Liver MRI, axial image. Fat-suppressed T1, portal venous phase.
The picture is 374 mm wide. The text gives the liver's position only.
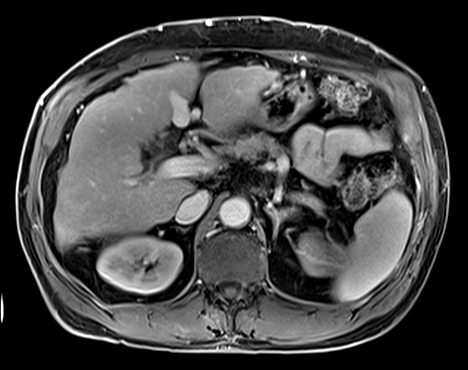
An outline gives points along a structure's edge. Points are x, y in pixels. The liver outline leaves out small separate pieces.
The outline of the liver runs through (178, 65) (193, 65) (199, 73) (199, 80) (193, 96) (191, 100) (181, 89) (169, 88) (166, 90) (166, 100) (171, 110) (171, 118) (166, 123) (160, 125) (150, 135) (137, 143) (138, 169) (123, 175) (120, 178) (120, 181) (124, 185) (128, 186) (154, 185) (163, 182) (184, 182) (190, 184) (193, 188) (181, 197) (177, 208) (169, 218) (166, 220) (157, 220) (138, 233) (90, 233) (78, 239) (70, 246) (62, 248) (59, 245) (59, 239) (56, 231) (60, 184) (62, 182) (63, 172) (72, 156) (75, 135) (84, 114) (91, 106) (95, 105) (105, 96) (110, 96) (116, 93) (122, 89) (129, 80) (135, 78) (139, 74) (144, 72) (154, 72) (163, 68) (170, 68). Another part of it: (255, 68) (261, 68) (267, 72) (276, 72) (276, 74) (269, 83) (257, 91) (257, 102) (248, 114) (228, 128) (214, 131) (206, 120) (206, 104) (202, 95) (203, 86) (207, 76) (215, 72) (229, 72) (234, 69) (247, 71).